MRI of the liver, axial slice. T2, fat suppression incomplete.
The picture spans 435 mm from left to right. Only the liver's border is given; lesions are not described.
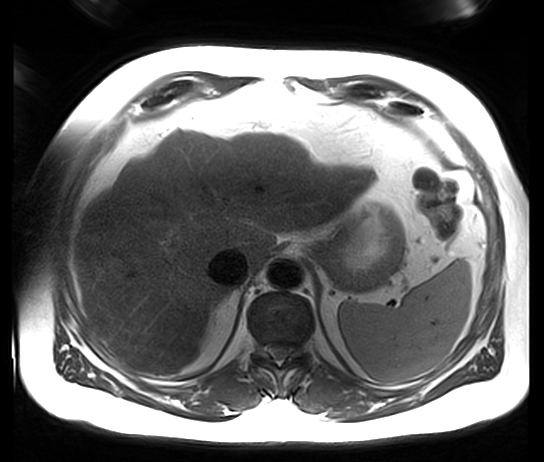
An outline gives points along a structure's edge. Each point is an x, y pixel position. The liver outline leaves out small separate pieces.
Liver outline: (178, 128) (199, 130) (226, 140) (247, 133) (278, 135) (306, 148) (323, 165) (370, 170) (372, 172) (372, 186) (338, 216) (320, 226) (300, 231) (289, 231) (288, 233) (277, 233) (275, 241) (278, 244) (289, 242) (291, 244) (290, 251) (265, 261) (261, 268) (254, 273) (247, 274) (247, 263) (238, 250) (221, 251) (204, 271) (216, 286) (231, 288) (233, 291) (204, 347) (192, 359) (175, 369) (145, 371) (135, 369) (117, 359) (94, 331) (84, 310) (81, 291) (76, 278) (74, 238) (76, 236) (76, 225) (81, 215) (131, 165) (142, 160) (157, 143) (165, 140).